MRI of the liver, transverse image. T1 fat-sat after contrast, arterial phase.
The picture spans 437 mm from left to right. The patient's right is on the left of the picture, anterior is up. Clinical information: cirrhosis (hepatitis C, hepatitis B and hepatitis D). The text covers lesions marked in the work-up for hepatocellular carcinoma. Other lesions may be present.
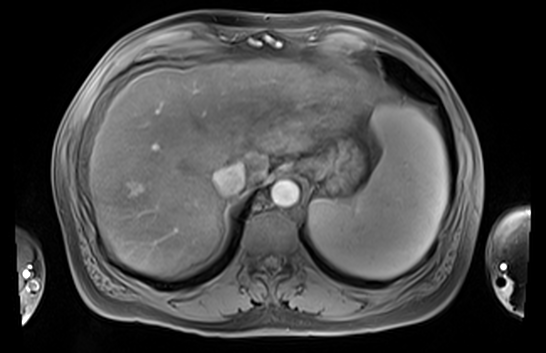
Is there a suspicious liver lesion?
There is a nodule of 18 mm in segment 7. It shows arterial phase hyperenhancement.
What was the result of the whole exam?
Reading of the full exam: LI-RADS category LR-5 (definitely HCC). Diagnosed as hepatocellular carcinoma on imaging.